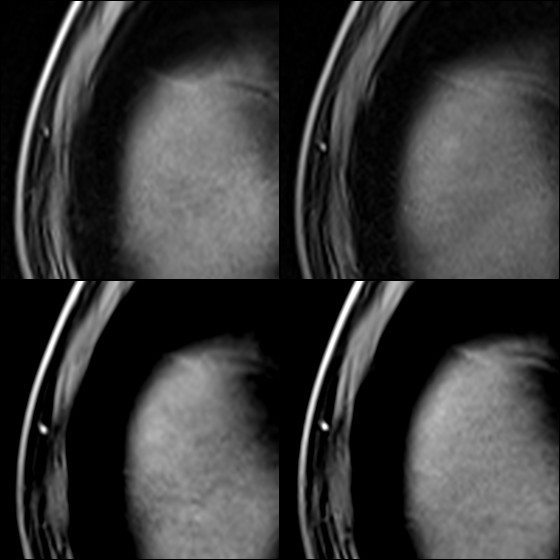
Hepatic MRI with an extracellular gadolinium agent, a panel of four enlarged axial views of the same region.
Top row, left to right: pre-contrast T1; arterial phase. Bottom row: portal venous phase; delayed phase.
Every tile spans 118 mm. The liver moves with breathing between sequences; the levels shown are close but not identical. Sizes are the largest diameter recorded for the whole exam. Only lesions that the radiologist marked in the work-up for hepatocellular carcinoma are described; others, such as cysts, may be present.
{"findings": "There is a 9 mm lesion in segment VIII. It shows arterial phase hyperenhancement. It cannot be told from the liver on pre-contrast T1.",
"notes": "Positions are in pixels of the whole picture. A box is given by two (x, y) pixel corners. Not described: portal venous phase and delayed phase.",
"position": "Position of the lesion on the arterial phase tile: (444, 135)-(460, 148).", "impression": "Lesion of 9 mm in segment VIII. LR-4 (probably HCC). Recorded as a presumed dysplastic nodule; not diagnosed as HCC."}